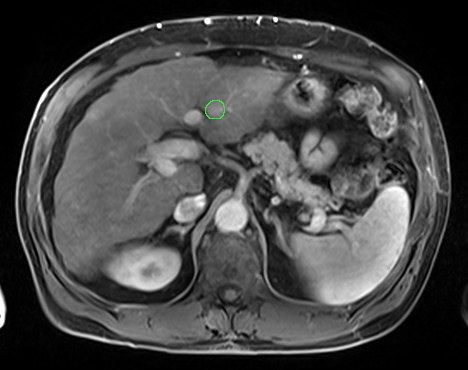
Liver MRI, transverse image.
T1 fat-sat after contrast, arterial phase.
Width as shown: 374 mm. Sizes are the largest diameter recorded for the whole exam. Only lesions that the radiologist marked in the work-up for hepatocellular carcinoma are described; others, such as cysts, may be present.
A 16 mm lesion in segment 3 is seen. It shows arterial phase hyperenhancement.
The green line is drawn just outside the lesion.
With all sequences, the radiologist's category is LI-RADS LR-4. Biopsy: moderately differentiated hepatocellular carcinoma.